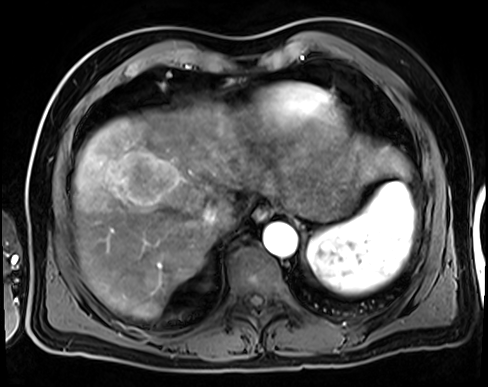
Liver MRI, transverse image.
Fat-suppressed T1, arterial phase.
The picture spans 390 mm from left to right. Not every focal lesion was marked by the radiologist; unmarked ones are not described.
This image shows an observation of 70 mm in segment VIII. It is hyperenhancing in the arterial phase.
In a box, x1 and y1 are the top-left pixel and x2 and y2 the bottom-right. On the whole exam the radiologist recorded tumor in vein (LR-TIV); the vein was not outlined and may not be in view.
The observation lies within x1=100 y1=153 x2=177 y2=204. Recorded diagnosis: HCC.